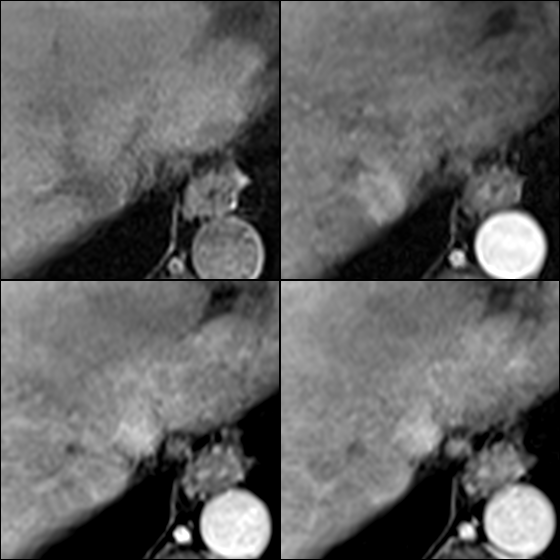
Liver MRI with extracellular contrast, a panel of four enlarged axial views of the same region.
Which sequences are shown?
Top row, left to right: pre-contrast T1; arterial phase. Bottom row: portal venous phase; delayed phase.
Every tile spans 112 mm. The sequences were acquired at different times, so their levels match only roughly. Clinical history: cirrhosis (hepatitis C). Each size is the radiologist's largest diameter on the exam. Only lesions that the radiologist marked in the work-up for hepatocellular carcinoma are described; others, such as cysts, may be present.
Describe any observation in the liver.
No hepatocellular carcinoma was diagnosed in this patient.